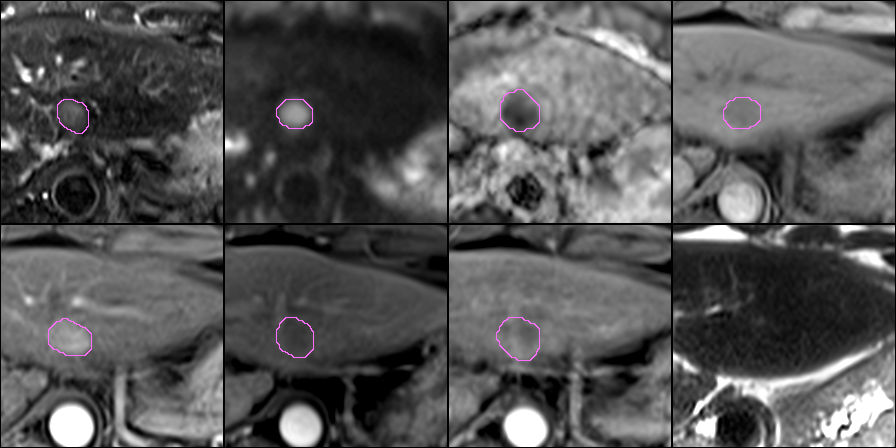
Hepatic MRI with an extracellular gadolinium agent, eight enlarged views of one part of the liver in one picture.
Top row, left to right: fat-suppressed T2; high-b DWI; ADC map; pre-contrast T1. Bottom row: arterial phase; portal venous phase; delayed phase; T2 HASTE.
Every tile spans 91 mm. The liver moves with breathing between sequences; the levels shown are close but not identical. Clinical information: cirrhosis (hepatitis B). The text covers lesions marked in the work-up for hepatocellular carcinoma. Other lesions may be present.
Reading: A lesion of 18 mm in segment III is seen. It is slightly brighter than the liver on T2. It is much brighter than the liver on high b-value diffusion. It has a lower ADC than the liver. It is hypointense on pre-contrast T1. It is hyperenhancing in the arterial phase. It is darker than the liver in the portal venous phase (washout). It shows washout in the delayed phase. The radiologist also recorded an enhancing capsule. It restricts diffusion: bright at high b-value and dark on the ADC map.
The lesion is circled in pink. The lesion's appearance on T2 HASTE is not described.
IMPRESSION: 18 mm segment III lesion. Major LI-RADS features recorded: arterial phase hyperenhancement, washout and an enhancing capsule. LR-5, definitely HCC. Biopsy: moderately differentiated hepatocellular carcinoma.